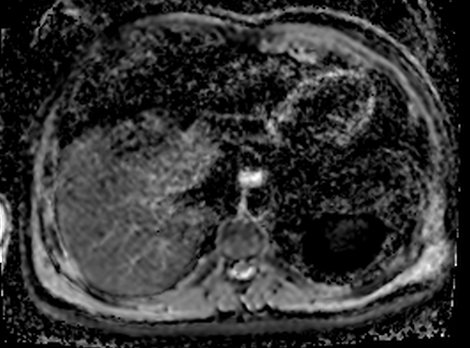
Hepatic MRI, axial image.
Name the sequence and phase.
ADC map.
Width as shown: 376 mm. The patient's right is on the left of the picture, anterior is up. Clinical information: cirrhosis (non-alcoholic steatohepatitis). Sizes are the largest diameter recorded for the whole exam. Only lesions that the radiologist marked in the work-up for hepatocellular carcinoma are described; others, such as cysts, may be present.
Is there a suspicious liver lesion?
No hepatocellular carcinoma was diagnosed in this patient.